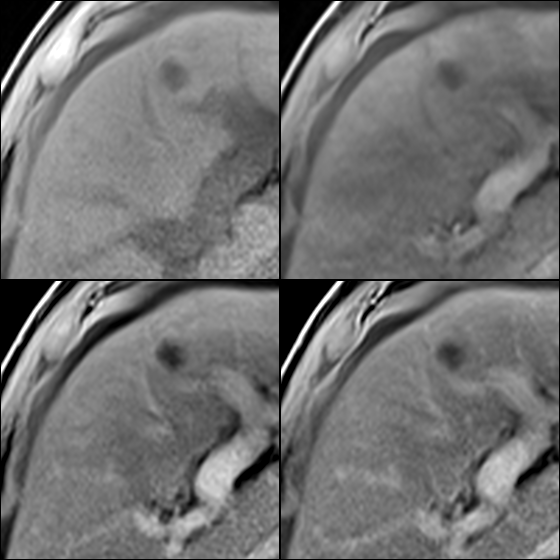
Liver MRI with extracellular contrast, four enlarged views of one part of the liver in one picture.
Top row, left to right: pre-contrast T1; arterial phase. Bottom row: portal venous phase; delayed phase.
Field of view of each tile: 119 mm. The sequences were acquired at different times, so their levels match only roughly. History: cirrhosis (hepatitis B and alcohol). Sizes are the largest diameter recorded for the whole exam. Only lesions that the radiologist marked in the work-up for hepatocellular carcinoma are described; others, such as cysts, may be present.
Conclusion: No hepatocellular carcinoma was diagnosed in this patient.